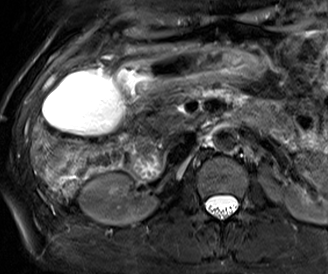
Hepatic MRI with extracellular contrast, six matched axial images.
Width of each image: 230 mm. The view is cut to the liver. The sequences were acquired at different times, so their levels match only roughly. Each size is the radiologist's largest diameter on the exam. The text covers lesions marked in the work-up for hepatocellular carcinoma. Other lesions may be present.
1. Fat-suppressed T2.
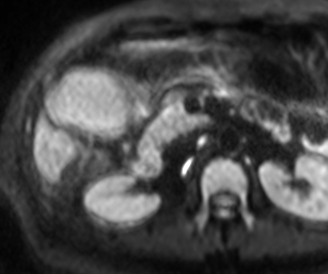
2. DWI at high b-value, b600. The 18 mm lesion in segment VI is not visible on high b-value diffusion.
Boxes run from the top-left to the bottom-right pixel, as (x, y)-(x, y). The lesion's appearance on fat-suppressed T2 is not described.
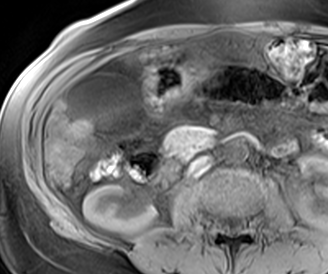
3. Fat-suppressed T1 before contrast. The lesion can be seen on pre-contrast T1. Bounding box of the lesion: (74, 121)-(91, 137).
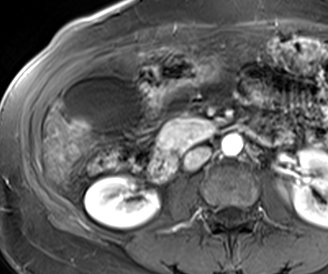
4. T1 fat-sat after contrast, arterial phase. The lesion can be seen in the arterial phase. The lesion lies within (71, 121)-(91, 136).
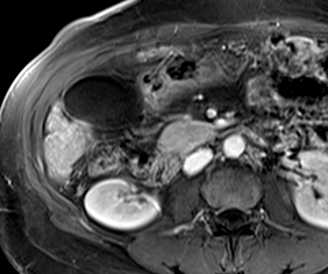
5. Portal venous phase T1 with fat suppression. The lesion cannot be told from the liver in the portal venous phase.
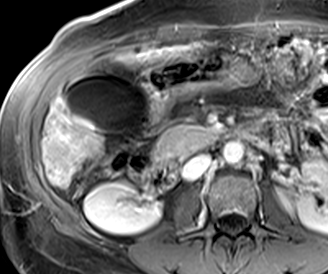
6. Delayed phase T1 with fat suppression. The lesion is darker than the liver in the delayed phase (washout). Position of the lesion: (72, 122)-(89, 137).
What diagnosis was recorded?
18 mm lesion in segment VI. Major LI-RADS features recorded: arterial phase hyperenhancement and washout. LI-RADS category LR-5 (definitely HCC). Diagnosed as hepatocellular carcinoma on imaging.